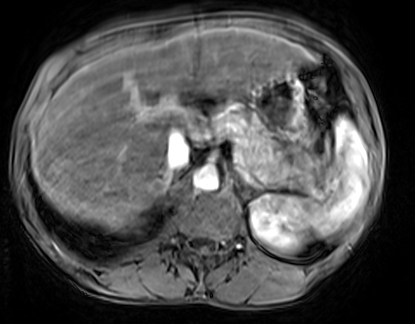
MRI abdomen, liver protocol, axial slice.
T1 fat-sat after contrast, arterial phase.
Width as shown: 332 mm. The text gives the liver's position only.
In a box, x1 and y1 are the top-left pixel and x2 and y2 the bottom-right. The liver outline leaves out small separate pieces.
The liver lies within x1=37 y1=30 x2=308 y2=223.